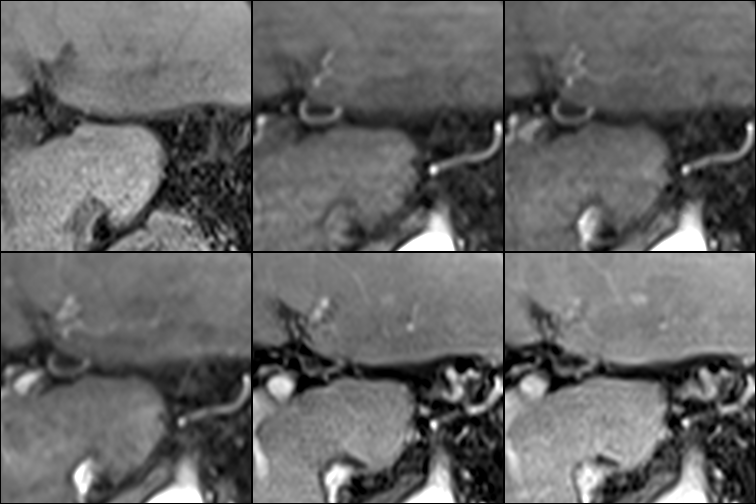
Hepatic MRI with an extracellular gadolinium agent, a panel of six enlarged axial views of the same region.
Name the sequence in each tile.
Top row, left to right: pre-contrast T1; first of three arterial acquisitions; second of three arterial acquisitions. Bottom row: third of three arterial acquisitions; portal venous phase; delayed phase.
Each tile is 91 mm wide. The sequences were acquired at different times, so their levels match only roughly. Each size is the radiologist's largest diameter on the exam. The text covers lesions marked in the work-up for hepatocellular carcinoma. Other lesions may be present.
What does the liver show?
This patient had no HCC. Background: cirrhosis.